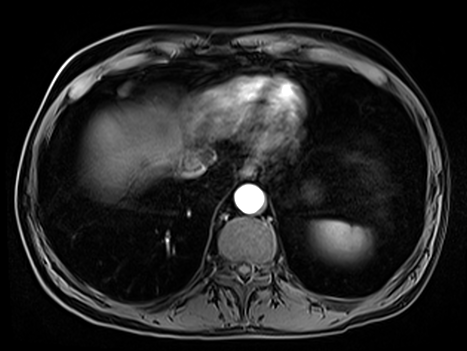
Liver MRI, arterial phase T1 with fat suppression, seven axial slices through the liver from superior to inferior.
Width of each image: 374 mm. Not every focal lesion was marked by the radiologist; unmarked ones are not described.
(1/7)
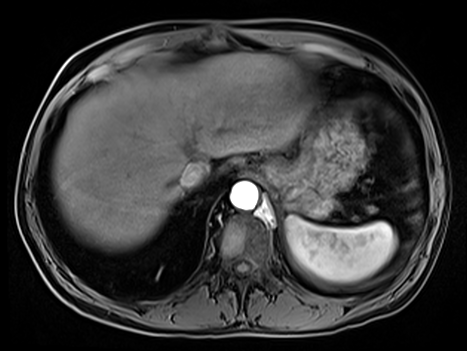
(2/7)
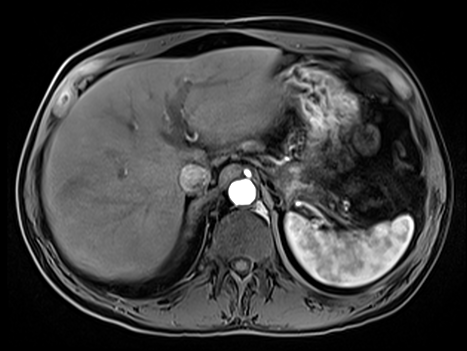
(3/7)
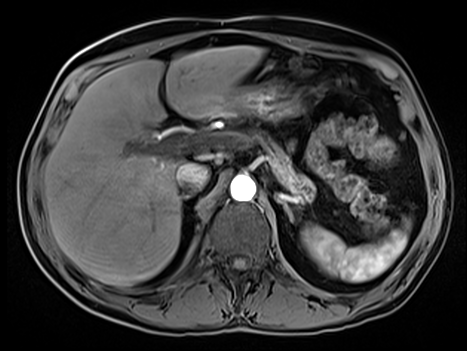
(4/7)
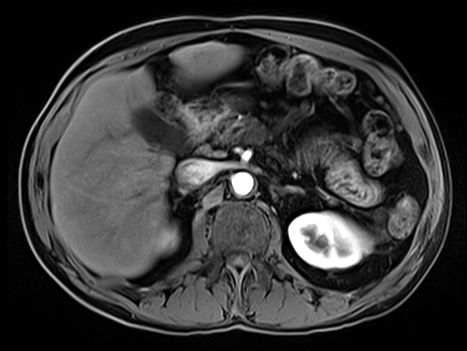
(5/7)
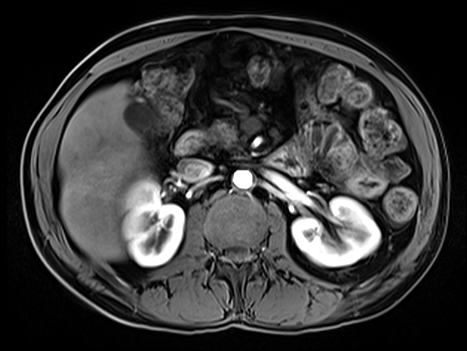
(6/7)
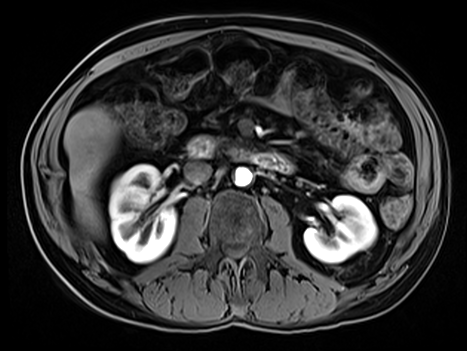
(7/7)
Impression: No HCC was found on this exam. Background: cirrhosis.